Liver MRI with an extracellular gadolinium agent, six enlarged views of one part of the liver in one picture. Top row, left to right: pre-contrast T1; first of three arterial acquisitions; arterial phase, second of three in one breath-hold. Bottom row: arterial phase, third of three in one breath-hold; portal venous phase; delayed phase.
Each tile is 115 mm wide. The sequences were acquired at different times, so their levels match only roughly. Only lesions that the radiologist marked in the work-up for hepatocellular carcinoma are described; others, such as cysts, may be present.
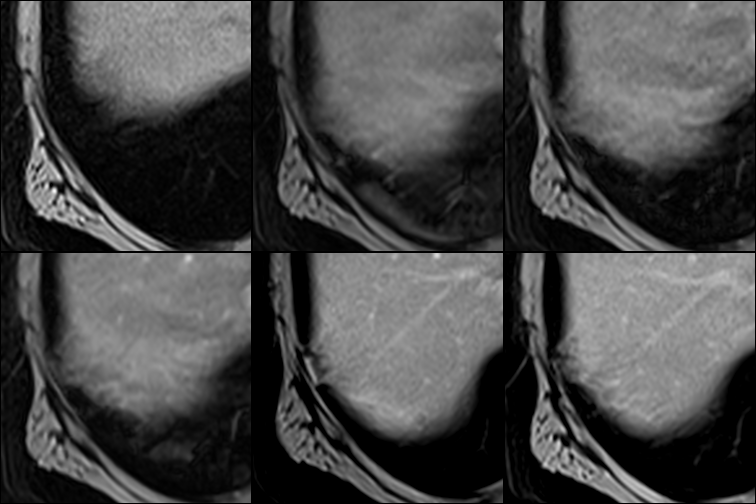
{"impression": "This patient had no HCC. The liver is cirrhotic."}